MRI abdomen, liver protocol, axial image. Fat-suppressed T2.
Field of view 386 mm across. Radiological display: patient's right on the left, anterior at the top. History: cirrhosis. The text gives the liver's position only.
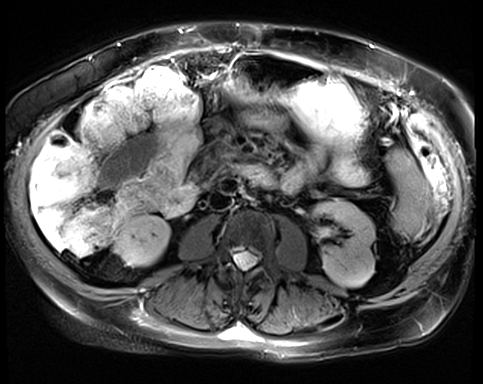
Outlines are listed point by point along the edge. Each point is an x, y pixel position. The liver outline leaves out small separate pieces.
The outline of the liver runs through (141, 138) (146, 138) (154, 146) (143, 160) (140, 169) (123, 180) (116, 181) (114, 183) (103, 180) (104, 166) (107, 162) (127, 146) (135, 143).